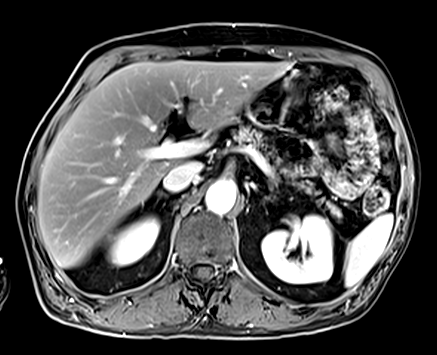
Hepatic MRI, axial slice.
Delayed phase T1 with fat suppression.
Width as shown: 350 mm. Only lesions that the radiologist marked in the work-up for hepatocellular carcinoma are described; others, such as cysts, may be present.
Impression: No hepatocellular carcinoma was diagnosed in this patient. Chronic liver disease without cirrhosis.